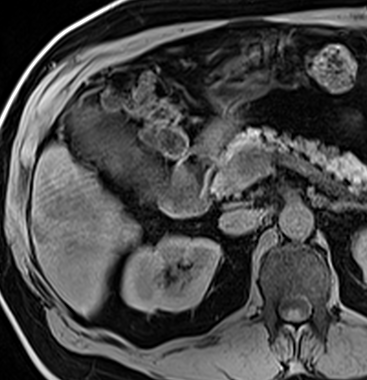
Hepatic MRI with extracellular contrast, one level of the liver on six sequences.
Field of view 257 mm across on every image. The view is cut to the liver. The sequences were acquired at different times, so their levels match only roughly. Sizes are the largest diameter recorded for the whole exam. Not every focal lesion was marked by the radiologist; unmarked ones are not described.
Image 1 of 6: Unenhanced T1 fat-sat. An 18 mm segment 5 nodule can be seen on pre-contrast T1.
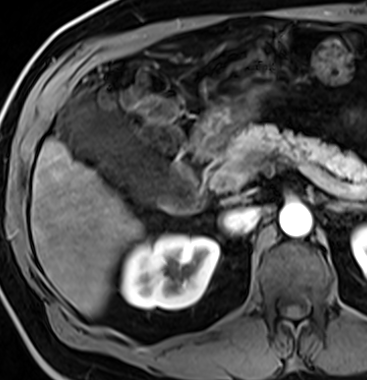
Image 2 of 6: Arterial phase, first of three in one breath-hold.
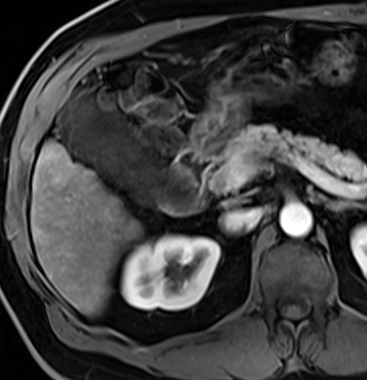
Image 3 of 6: Arterial phase, second of three in one breath-hold.
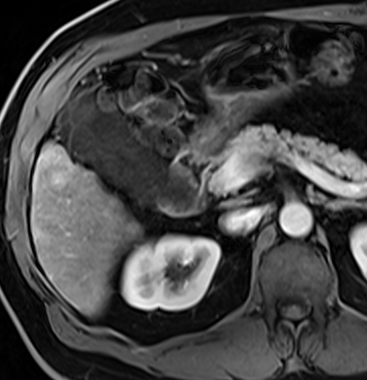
Image 4 of 6: Arterial phase, third of three in one breath-hold. The nodule is hyperintense in the arterial phase.
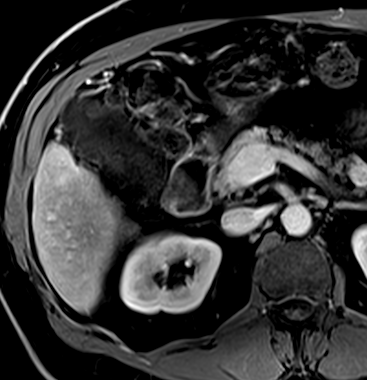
Image 5 of 6: Portal venous phase T1 with fat suppression. The nodule remains hyperintense to the liver in the portal venous phase without washout and has no enhancing capsule.
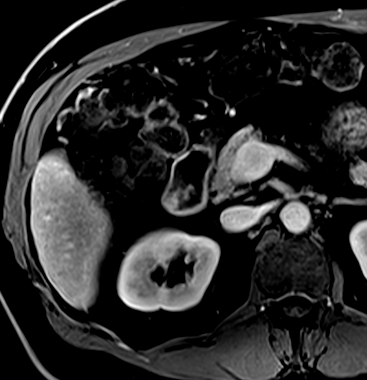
Image 6 of 6: Delayed phase T1 with fat suppression. The nodule does not wash out in the delayed phase.
It is cut away from its widest part on these views. LI-RADS LR-4. The major features alone give LR-3; ancillary features allow a step up to LR-4. Recorded as a presumed dysplastic nodule; not diagnosed as HCC.